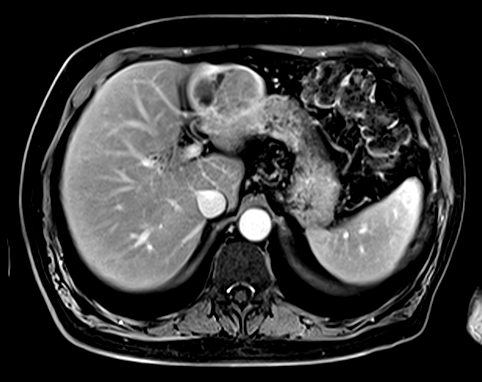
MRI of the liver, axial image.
T1 fat-sat after contrast, delayed phase.
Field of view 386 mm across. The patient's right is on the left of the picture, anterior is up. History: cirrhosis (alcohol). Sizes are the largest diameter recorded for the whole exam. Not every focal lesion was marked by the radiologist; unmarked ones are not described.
6.2 cm mass in segments 2 and 3. It shows subtle washout in the delayed phase and is bordered by an enhancing capsule.
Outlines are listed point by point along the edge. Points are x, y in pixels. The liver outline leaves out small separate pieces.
With all sequences, the radiologist's category is LI-RADS LR-5. Diagnosed as hepatocellular carcinoma on imaging.
The outline of the liver runs through 140,61 174,61 188,68 191,66 198,66 200,64 233,61 257,71 265,80 271,91 270,100 251,121 245,135 237,141 237,149 240,152 243,161 243,176 240,180 237,193 229,205 210,224 196,256 185,270 176,279 161,284 158,287 123,287 121,285 114,285 111,282 108,282 94,269 91,263 79,250 77,244 69,235 66,224 63,220 63,161 66,149 71,139 72,127 85,108 88,99 101,83 112,77 121,69 128,68.